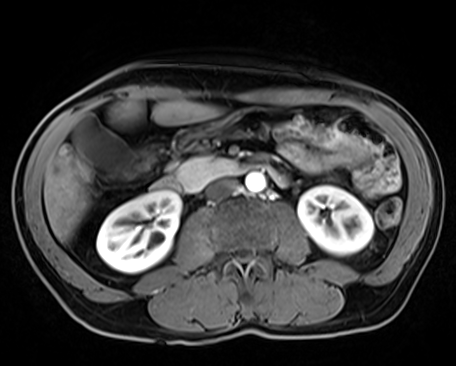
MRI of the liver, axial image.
T1 fat-sat after contrast, arterial phase.
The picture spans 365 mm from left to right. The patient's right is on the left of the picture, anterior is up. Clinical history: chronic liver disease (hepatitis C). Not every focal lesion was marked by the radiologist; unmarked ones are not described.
IMPRESSION: No hepatocellular carcinoma was diagnosed in this patient.
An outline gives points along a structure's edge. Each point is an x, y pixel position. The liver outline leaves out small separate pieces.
Liver outline: (57, 170) (61, 173) (69, 174) (83, 182) (91, 193) (90, 205) (76, 229) (68, 239) (60, 238) (55, 231) (45, 198) (47, 180). Another part of it: (175, 100) (216, 107) (223, 109) (224, 111) (209, 119) (190, 121) (188, 123) (163, 125) (157, 122) (153, 116) (153, 112) (156, 107) (161, 103). A separate part of the liver in this plane: (125, 101) (145, 102) (143, 117) (128, 128) (116, 126) (109, 118) (109, 111) (117, 103).